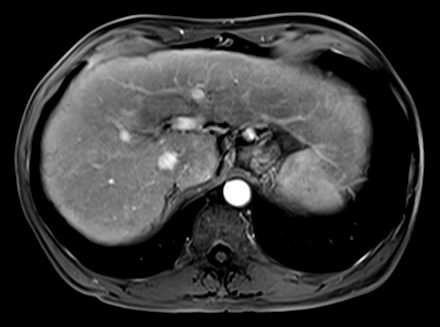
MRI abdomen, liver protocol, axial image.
T1 fat-sat after contrast, portal venous phase.
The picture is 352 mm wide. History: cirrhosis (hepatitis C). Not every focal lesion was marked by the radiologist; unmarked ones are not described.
Reading: 17 mm segment 1 lesion. It stays brighter than the liver in the portal venous phase (no washout).
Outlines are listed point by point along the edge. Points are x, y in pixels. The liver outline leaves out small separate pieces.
Outline of the lesion: 202,168 206,168 209,171 209,176 202,182 197,182 195,180 195,175.
Conclusion: With all sequences, the radiologist's category is LR-5 (definitely HCC). Diagnosed as hepatocellular carcinoma on imaging.
The outline of the liver runs through 187,50 252,50 254,52 281,53 294,62 306,65 319,75 324,75 329,80 346,87 362,109 370,133 370,158 363,184 358,192 355,195 349,195 343,190 324,161 314,153 296,143 284,140 266,125 253,121 251,123 223,126 214,131 217,168 214,185 202,192 190,195 175,212 169,221 169,225 155,239 141,244 113,246 96,239 79,227 69,210 55,198 44,167 44,146 47,129 65,90 74,77 83,72 86,67 104,57 140,55 153,52 185,52.